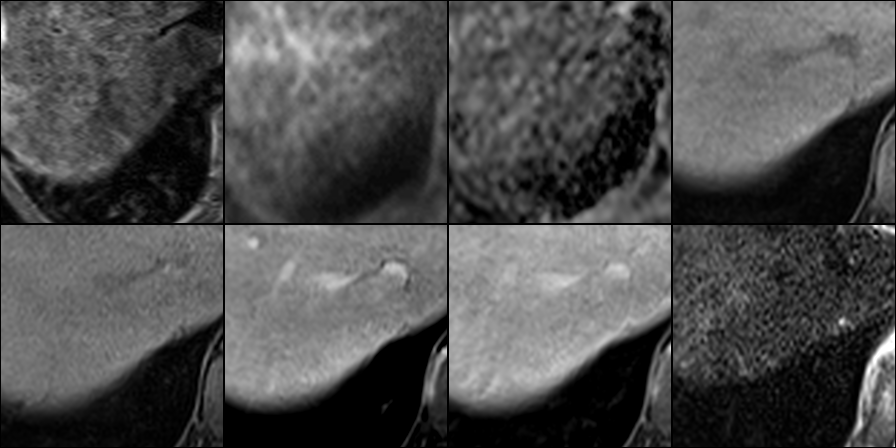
MRI of the liver with extracellular contrast, a panel of eight enlarged axial views of the same region.
Tiles from left to right. Upper row: fat-suppressed T2; high-b DWI; ADC map; pre-contrast T1. Lower row: arterial phase; portal venous phase; delayed phase; T2 HASTE.
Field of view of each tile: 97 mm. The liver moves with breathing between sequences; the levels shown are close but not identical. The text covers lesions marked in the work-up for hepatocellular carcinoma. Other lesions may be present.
No hepatocellular carcinoma was diagnosed in this patient. Known cirrhosis.